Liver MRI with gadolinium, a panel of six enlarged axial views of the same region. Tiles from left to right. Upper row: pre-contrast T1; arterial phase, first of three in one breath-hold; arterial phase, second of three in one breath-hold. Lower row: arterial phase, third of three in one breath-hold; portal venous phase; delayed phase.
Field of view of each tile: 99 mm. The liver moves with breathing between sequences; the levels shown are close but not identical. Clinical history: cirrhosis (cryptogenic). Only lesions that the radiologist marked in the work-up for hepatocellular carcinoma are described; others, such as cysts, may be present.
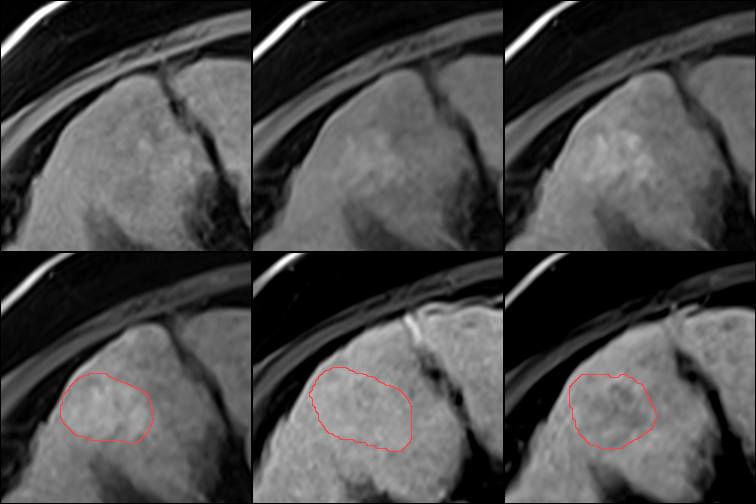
Findings: This image shows a 45 mm segment 4 observation. It shows arterial phase hyperenhancement. It is about isointense to the liver in the portal venous phase and shows no capsule. It shows subtle washout in the delayed phase. It is not visible on pre-contrast T1.
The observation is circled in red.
IMPRESSION: 45 mm observation in segment 4. LI-RADS LR-5. HCC by imaging criteria.